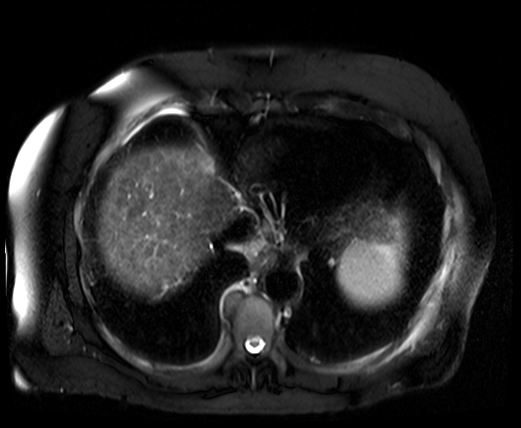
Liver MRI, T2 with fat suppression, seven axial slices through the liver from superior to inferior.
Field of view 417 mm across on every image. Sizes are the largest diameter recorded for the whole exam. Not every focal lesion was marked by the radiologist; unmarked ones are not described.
1.
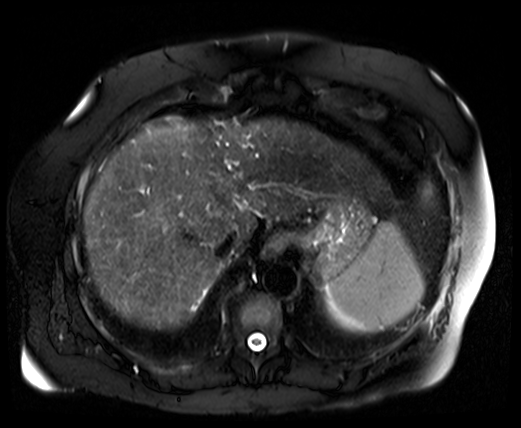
2.
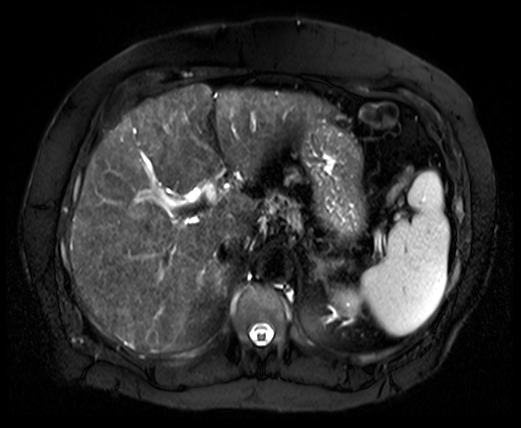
3. A 14 mm lesion in segment 5 is slightly brighter than the liver on T2.
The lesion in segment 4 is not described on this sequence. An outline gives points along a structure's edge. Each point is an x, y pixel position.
Outline of the lesion in segment 5: 137,206 144,206 147,212 140,217 134,218 132,217 131,212.
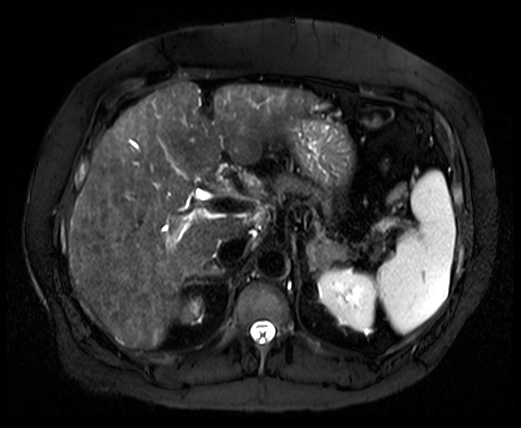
4. A 25 mm lesion in segment 3 has nearly the same signal as the liver on T2. The outline of the lesion in segment 3 runs through 240,137 250,137 255,140 260,147 259,155 250,163 240,162 235,158 232,151 233,143.
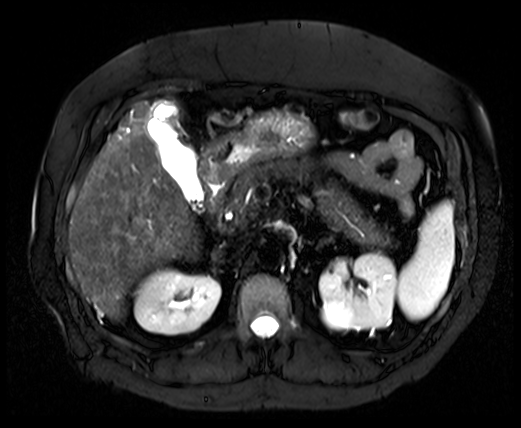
5.
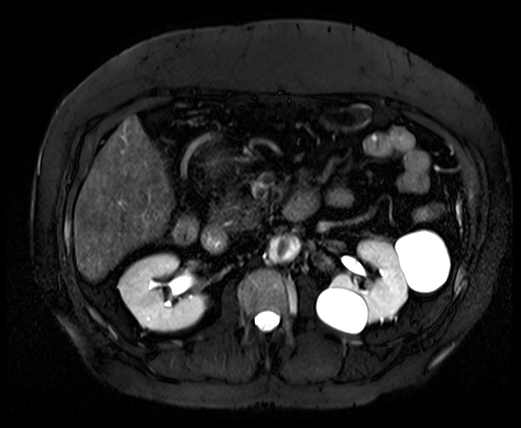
6.
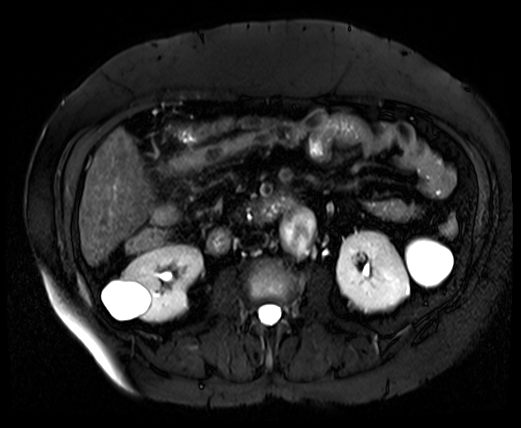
7.
Findings: The lesion of 17 mm in segment 6 cannot be told from the liver on T2. The 11 mm segment 7 lesion is not visible on T2.
IMPRESSION: Five lesions marked on this exam: 15 mm segment 4 lesion, LR-4, presumed dysplastic nodule; 11 mm lesion in segment 7, LR-3, presumed dysplastic nodule; lesion of 25 mm in segment 3, LR-5, HCC by imaging; 14 mm lesion in segment 5, LR-5, HCC by imaging; 17 mm lesion in segment 6, LR-5, HCC by imaging. Multiple tumors, early stage by the Barcelona criteria. The liver is cirrhotic. The radiologist recorded moderate cirrhotic distortion and varices as a sign of portal hypertension.